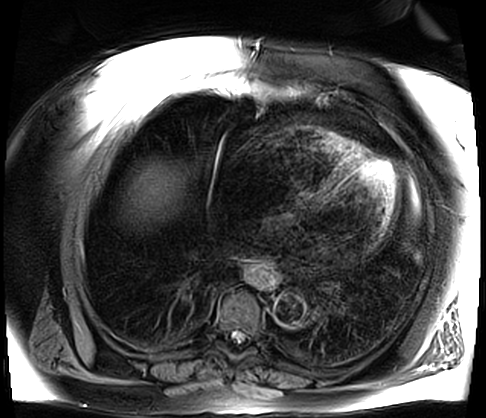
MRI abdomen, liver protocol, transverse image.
Fat-suppressed T2.
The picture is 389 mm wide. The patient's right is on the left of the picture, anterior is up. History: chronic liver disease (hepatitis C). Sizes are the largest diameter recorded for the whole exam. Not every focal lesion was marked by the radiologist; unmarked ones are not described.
No hepatocellular carcinoma was diagnosed in this patient.
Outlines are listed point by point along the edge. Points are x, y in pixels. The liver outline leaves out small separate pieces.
The liver's border passes through (165, 163) (170, 163) (180, 168) (185, 176) (185, 199) (179, 211) (161, 225) (151, 228) (145, 228) (130, 222) (125, 218) (122, 212) (122, 201) (125, 197) (125, 193) (128, 188) (145, 173).